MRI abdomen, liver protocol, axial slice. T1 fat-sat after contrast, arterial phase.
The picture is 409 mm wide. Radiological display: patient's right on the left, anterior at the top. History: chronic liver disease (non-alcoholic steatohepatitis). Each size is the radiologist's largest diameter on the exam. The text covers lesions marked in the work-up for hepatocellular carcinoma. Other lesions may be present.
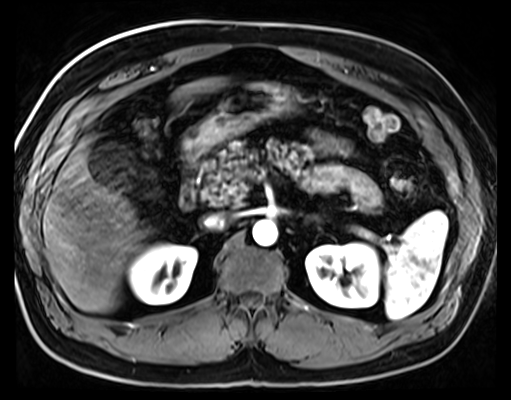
- Impression: No HCC was found on this exam.
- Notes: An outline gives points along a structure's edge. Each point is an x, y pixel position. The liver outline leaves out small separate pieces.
Liver outline: (92, 131) (94, 131) (94, 139) (90, 158) (86, 164) (86, 171) (98, 185) (111, 194) (124, 199) (128, 203) (141, 236) (141, 244) (139, 248) (131, 252) (123, 263) (121, 271) (121, 295) (118, 303) (114, 309) (106, 312) (92, 312) (84, 310) (73, 302) (61, 283) (53, 260) (51, 259) (48, 246) (48, 218) (56, 189) (74, 150) (80, 141). A separate part of the liver in this plane: (209, 77) (228, 78) (229, 80) (217, 89) (191, 93) (181, 96) (178, 99) (173, 99) (174, 93) (180, 88).